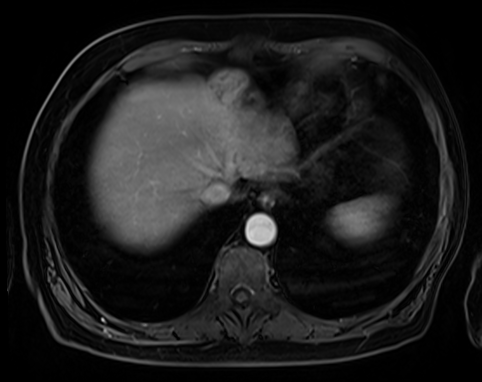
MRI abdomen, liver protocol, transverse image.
Arterial phase T1 with fat suppression.
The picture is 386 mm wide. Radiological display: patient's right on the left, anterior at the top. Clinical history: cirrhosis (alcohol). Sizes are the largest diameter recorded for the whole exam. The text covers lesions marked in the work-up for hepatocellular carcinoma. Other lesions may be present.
- Findings: This image shows a 6.2 cm mass in segments II and III. It is darker than the liver in the arterial phase. This slice passes off its center. The radiologist also recorded arterial phase hyperenhancement, which is hard to see on this image.
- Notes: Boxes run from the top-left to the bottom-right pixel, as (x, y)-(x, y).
- Position: The mass lies within (208, 69)-(261, 110).